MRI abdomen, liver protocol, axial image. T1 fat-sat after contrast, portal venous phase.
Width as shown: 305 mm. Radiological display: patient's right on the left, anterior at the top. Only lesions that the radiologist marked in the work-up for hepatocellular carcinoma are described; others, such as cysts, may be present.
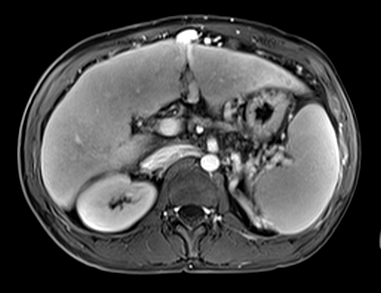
Impression: No hepatocellular carcinoma was diagnosed in this patient. Background: cirrhosis.